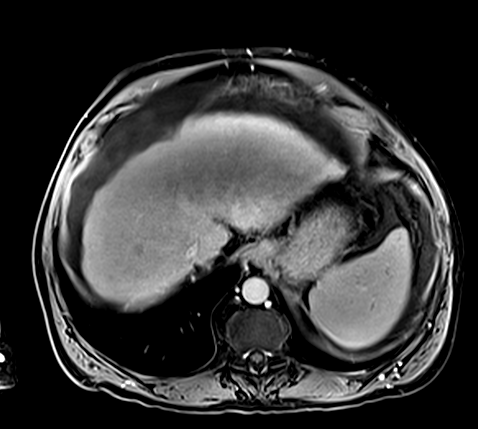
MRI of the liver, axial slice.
T1 fat-sat after contrast, delayed phase.
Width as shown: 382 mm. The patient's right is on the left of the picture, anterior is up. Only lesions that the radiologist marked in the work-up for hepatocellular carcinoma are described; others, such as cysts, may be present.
15 mm lesion in segment 7. It washes out in the delayed phase. The radiologist also recorded an enhancing capsule in the delayed phase.